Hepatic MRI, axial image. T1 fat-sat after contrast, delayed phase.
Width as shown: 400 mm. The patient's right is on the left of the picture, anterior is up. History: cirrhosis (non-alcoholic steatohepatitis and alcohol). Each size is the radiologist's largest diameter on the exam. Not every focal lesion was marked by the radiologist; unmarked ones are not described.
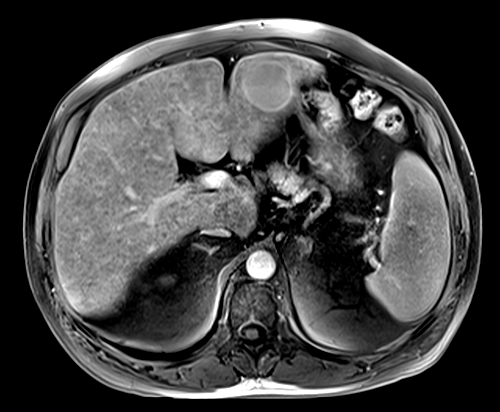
Description: 42 mm segment III observation. It has nearly the same signal as the liver in the delayed phase and has an enhancing capsule. The radiologist also recorded washout in the delayed phase, which is at most subtle on this image.
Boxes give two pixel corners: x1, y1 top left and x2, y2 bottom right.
Bounding box of the observation: x1=245 y1=61 x2=290 y2=109.